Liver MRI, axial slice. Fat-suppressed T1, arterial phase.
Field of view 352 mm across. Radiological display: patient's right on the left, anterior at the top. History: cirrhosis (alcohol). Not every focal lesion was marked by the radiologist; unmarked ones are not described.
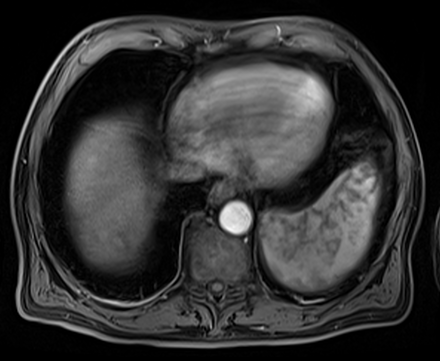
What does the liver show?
There is a 9 mm observation in segment VIII. It shows arterial phase hyperenhancement.
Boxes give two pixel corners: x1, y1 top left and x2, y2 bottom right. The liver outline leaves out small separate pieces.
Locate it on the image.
Bounding box of the observation: x1=89 y1=155 x2=97 y2=162.
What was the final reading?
On the whole exam it was read as LI-RADS LR-4. The radiologist's working diagnosis was a dysplastic nodule.
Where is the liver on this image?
The liver lies within x1=68 y1=123 x2=147 y2=264.